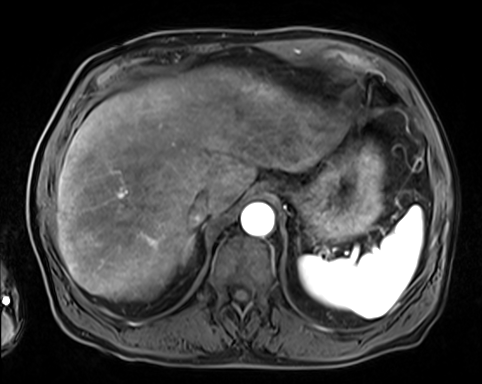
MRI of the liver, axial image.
Arterial phase T1 with fat suppression.
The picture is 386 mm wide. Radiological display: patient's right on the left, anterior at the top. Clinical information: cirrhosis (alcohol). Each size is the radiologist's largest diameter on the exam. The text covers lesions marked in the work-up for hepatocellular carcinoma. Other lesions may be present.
- Impression: No HCC was found on this exam.